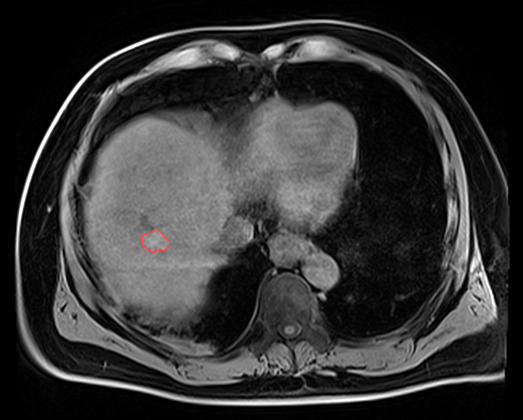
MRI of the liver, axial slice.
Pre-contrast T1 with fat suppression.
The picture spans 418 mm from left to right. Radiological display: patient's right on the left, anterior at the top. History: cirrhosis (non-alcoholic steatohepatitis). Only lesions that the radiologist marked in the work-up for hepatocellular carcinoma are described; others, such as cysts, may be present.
Lesion of 26 mm in segment 8. It has high signal on pre-contrast T1. It is cut away from its widest part here.
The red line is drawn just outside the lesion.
Reading of the full exam: LI-RADS category LR-3 (intermediate probability of malignancy). The radiologist's working diagnosis was a dysplastic nodule.